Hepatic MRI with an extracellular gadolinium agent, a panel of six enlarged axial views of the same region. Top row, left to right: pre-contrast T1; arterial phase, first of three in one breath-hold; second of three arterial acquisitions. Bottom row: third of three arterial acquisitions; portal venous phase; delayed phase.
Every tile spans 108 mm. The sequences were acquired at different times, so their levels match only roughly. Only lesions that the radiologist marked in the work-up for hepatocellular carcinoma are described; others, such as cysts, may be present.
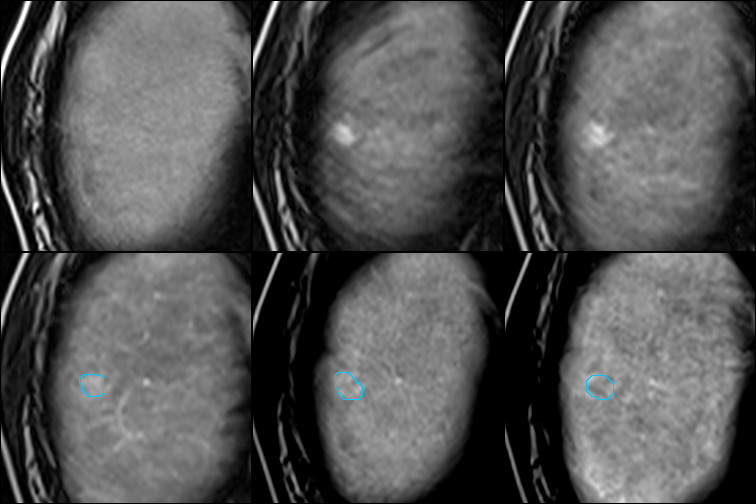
Findings: An observation of 14 mm in segment VII is seen. It shows arterial phase hyperenhancement. It has nearly the same signal as the liver in the portal venous phase and is bordered by an enhancing capsule. It shows subtle washout in the delayed phase.
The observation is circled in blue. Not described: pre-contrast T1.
Conclusion: 14 mm observation in segment VII. LI-RADS category LR-5 (definitely HCC). Diagnosed as hepatocellular carcinoma on imaging.